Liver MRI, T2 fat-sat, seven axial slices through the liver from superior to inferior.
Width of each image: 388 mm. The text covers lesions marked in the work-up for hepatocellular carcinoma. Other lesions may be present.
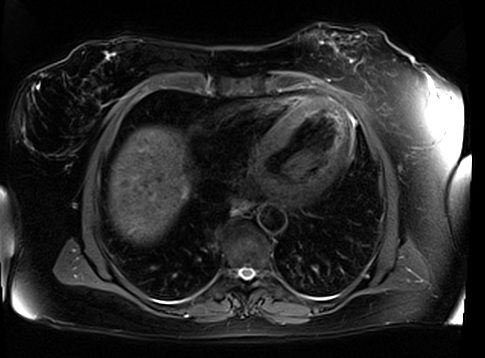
1.
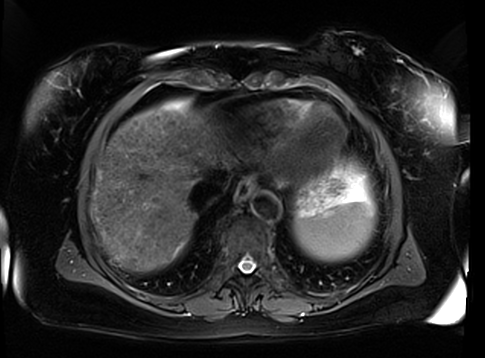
2.
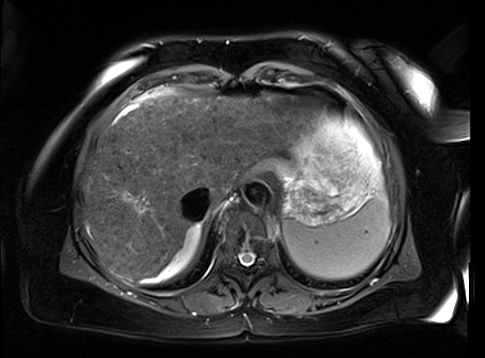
3.
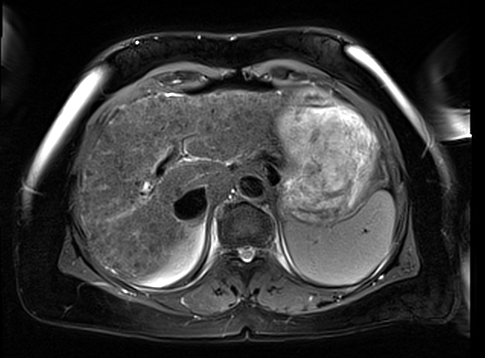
4.
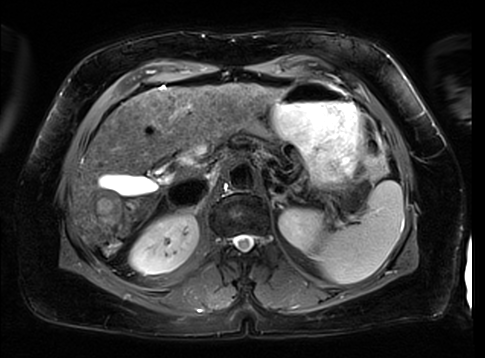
5. A 30 mm lesion in segment 5 is slightly brighter than the liver on T2.
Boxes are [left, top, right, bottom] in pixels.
Bounding box of the lesion in segment 5: [94, 191, 120, 225].
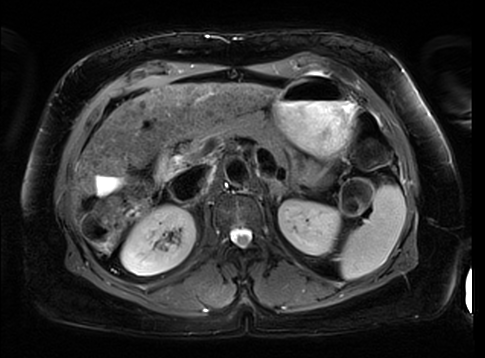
6. The lesion in segment 5 is seen again. The lesion in segment 5 lies within [95, 197, 120, 223].
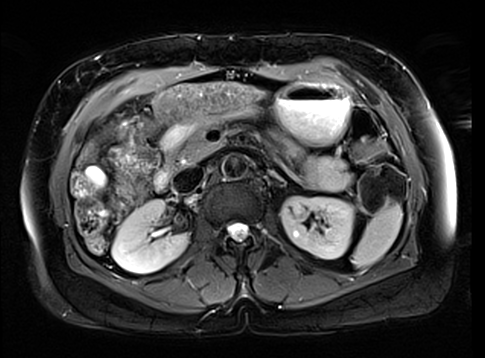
7.
- Findings: The 13 mm lesion in segment 8 has no correlate on T2. The lesion of 16 mm in segment 4 cannot be told from the liver on T2.
- Impression: Marked on the whole exam (three): 30 mm segment 5 lesion, LR-5, biopsy-proven HCC; 16 mm segment 4 lesion, LR-3, presumed dysplastic nodule; lesion of 13 mm in segment 8, LR-3, presumed dysplastic nodule. Recorded pattern: single tumor; Barcelona criteria: early stage. The liver is cirrhotic. The radiologist recorded moderate cirrhotic distortion, a nodular contour and varices as a sign of portal hypertension.